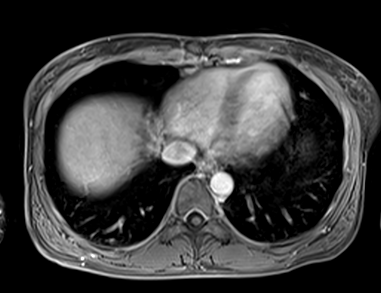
Liver MRI, fat-suppressed T1, delayed phase, seven axial slices through the liver from superior to inferior.
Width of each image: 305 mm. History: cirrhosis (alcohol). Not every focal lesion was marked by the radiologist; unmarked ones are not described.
Image 1
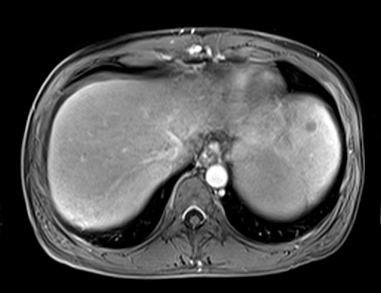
Image 2
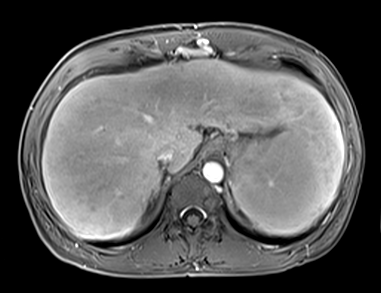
Image 3
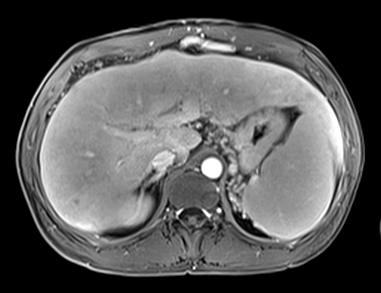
Image 4
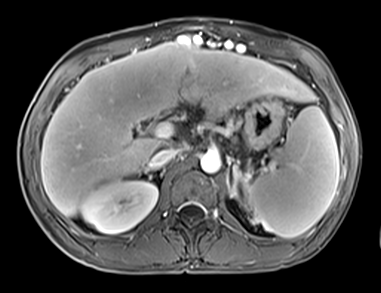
Image 5
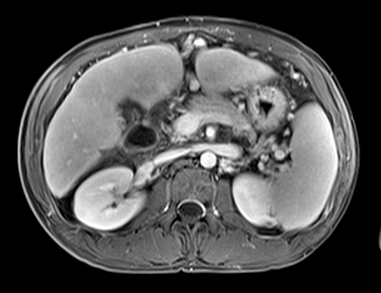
Image 6
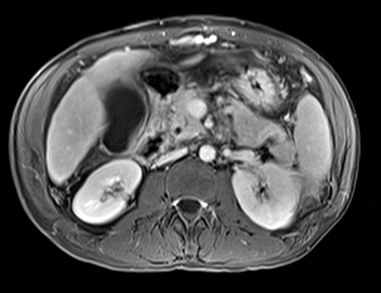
Image 7
No hepatocellular carcinoma was diagnosed in this patient.